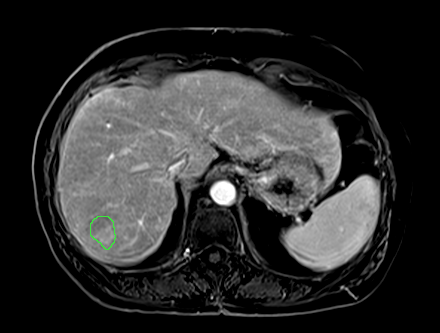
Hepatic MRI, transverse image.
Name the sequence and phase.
Portal venous phase T1 with fat suppression.
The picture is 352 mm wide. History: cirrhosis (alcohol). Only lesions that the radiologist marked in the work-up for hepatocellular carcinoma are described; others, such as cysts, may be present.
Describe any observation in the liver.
Mass of 30 mm in segment 7. It shows subtle washout in the portal venous phase. An enhancing capsule in the portal venous phase was recorded for this lesion.
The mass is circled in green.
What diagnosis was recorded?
On the whole exam it was read as LR-5, definitely HCC. Diagnosed as hepatocellular carcinoma on imaging.